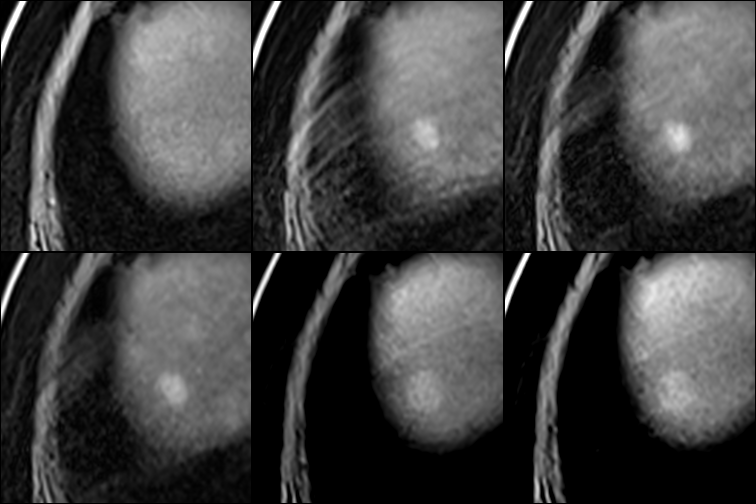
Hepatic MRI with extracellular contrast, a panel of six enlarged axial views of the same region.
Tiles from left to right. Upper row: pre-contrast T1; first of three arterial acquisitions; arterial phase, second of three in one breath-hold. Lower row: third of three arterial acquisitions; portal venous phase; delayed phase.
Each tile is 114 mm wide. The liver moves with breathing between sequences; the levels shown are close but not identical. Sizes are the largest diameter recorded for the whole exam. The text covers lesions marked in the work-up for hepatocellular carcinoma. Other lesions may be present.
Reading: This image shows a nodule of 19 mm in segment 8. It shows arterial phase hyperenhancement. It is brighter than the liver in the portal venous phase and has no enhancing capsule. It is brighter than the liver in the delayed phase. It has no correlate on pre-contrast T1. Washout was recorded for this lesion but is not obvious on these views.
Conclusion: 19 mm nodule in segment 8. LR-4, probably HCC. The major features alone would give LR-5; the radiologist chose one step lower. Recorded as a presumed dysplastic nodule; not diagnosed as HCC.